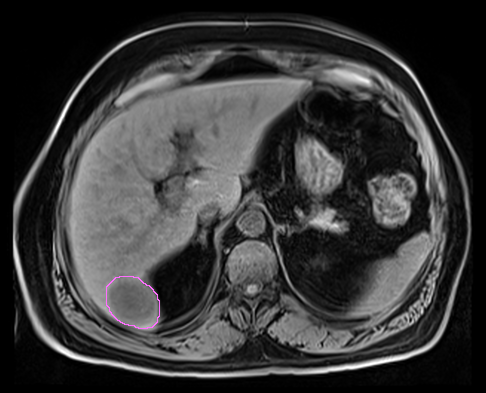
MRI abdomen, liver protocol, axial slice.
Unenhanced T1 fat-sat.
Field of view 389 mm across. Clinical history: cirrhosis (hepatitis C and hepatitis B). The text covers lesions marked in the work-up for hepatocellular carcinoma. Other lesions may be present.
FINDINGS: 5.0 cm observation in segments 6 and 7. It is hypointense on pre-contrast T1.
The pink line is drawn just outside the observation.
IMPRESSION: With all sequences, the radiologist's category is LR-5, definitely HCC. HCC by imaging criteria.